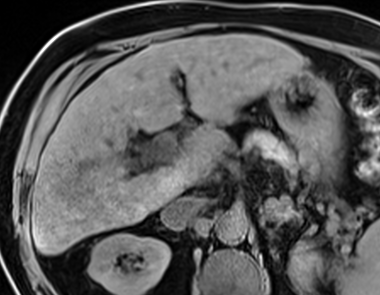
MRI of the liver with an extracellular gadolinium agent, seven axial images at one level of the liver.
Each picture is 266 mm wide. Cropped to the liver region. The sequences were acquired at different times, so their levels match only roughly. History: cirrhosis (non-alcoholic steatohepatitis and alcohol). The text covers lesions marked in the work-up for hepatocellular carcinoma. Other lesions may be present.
1. Pre-contrast T1 with fat suppression. The mass of 63 mm in segments 5, 6, 7 and 8 has no correlate on pre-contrast T1.
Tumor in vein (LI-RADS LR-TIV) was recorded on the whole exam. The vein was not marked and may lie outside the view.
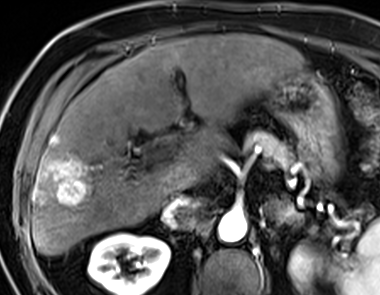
2. T1 fat-sat after contrast, arterial phase. The mass enhances more than the liver in the arterial phase.
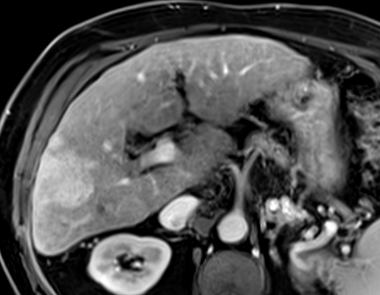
3. Portal venous phase T1 with fat suppression. The mass remains hyperintense to the liver in the portal venous phase without washout and shows no capsule.
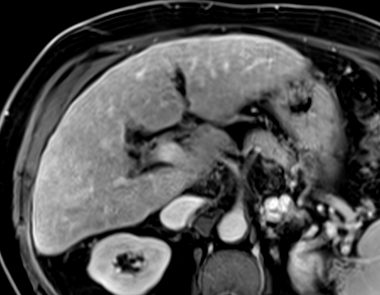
4. Delayed phase T1 with fat suppression. The mass stays brighter than the liver in the delayed phase (no washout).
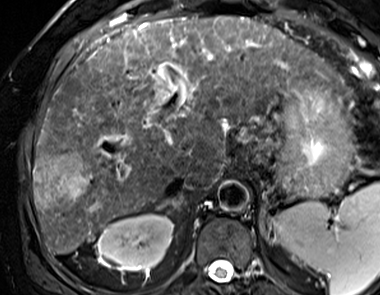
5. T2 fat-sat. The mass is brighter than the liver on T2.
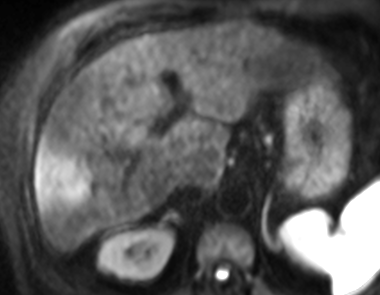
6. Diffusion-weighted, high b-value (b = 600). The mass is brighter than the liver on high b-value diffusion.
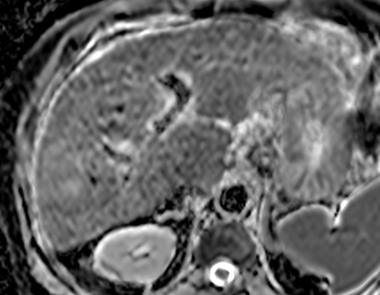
7. ADC map. The mass can be seen on the ADC map.
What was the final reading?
Mass of 63 mm in segments 5, 6, 7 and 8. Further features on the exam: mosaic architecture. Biopsy showed hepatocellular carcinoma.